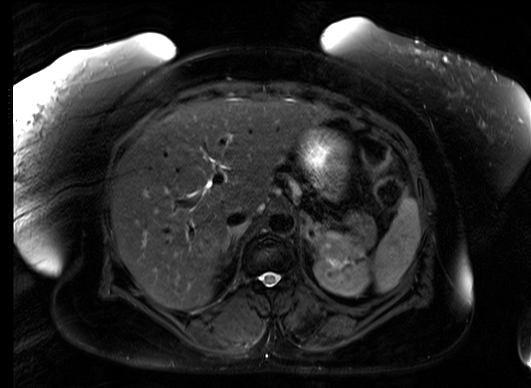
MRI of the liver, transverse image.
Fat-suppressed T2.
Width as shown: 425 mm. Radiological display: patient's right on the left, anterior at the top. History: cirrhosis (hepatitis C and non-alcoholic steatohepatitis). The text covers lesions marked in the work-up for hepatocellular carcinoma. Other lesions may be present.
FINDINGS: An observation of 30 mm in segment VII is seen. It is mildly hyperintense on T2. This slice passes off its center.